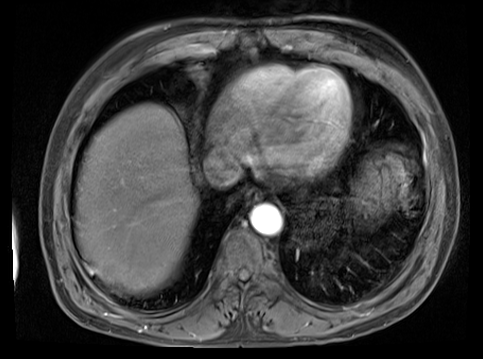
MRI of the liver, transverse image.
Fat-suppressed T1, arterial phase.
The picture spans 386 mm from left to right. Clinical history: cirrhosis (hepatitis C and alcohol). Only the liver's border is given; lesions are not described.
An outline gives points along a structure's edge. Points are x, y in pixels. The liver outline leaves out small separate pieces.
Liver outline: 145,106 155,106 165,110 174,119 181,132 184,143 187,183 194,201 194,206 186,231 182,253 172,271 154,286 132,291 119,287 106,280 99,269 88,257 80,234 79,194 84,169 97,139 107,128 122,116.